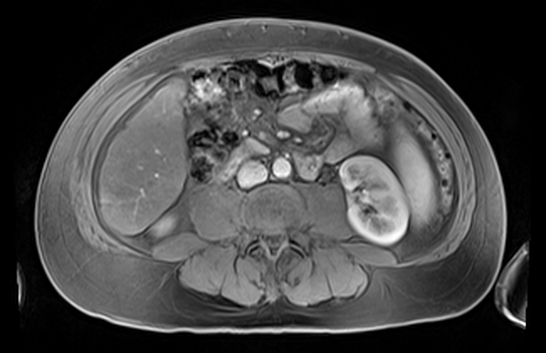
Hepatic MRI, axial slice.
Fat-suppressed T1, arterial phase.
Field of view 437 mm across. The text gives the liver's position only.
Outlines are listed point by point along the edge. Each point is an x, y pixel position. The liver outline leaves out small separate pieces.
Liver outline: 180,76 184,78 187,86 184,99 185,146 187,150 187,160 182,174 182,179 177,187 177,194 167,211 154,218 146,228 139,233 131,236 125,236 116,226 116,222 104,210 97,194 97,163 101,155 101,150 118,131 124,120 131,113 139,102 141,96 146,91 162,84 165,81 170,81.